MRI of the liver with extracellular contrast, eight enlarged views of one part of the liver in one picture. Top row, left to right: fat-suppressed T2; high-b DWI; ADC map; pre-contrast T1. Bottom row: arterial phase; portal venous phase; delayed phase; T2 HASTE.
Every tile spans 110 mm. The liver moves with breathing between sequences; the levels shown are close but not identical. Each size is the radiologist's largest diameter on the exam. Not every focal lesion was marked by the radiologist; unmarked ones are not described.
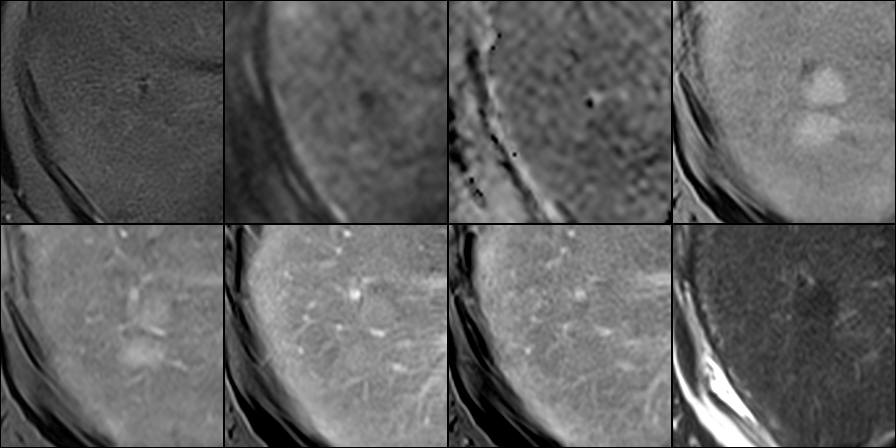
Reading: There is a 26 mm lesion in segment VIII. It has high signal on pre-contrast T1. It is hyperintense in the arterial phase. It shows no washout in the portal venous phase and shows no capsule. It cannot be told from the liver on T2, on high b-value diffusion, on the ADC map or in the delayed phase. No restricted diffusion is seen. These views pass off its widest part.
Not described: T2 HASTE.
IMPRESSION: 26 mm lesion in segment VIII. Major features: arterial phase hyperenhancement. LI-RADS category LR-3 (intermediate probability of malignancy). The major features alone would give LR-4; the radiologist chose one step lower. Recorded as a presumed dysplastic nodule; not diagnosed as HCC.